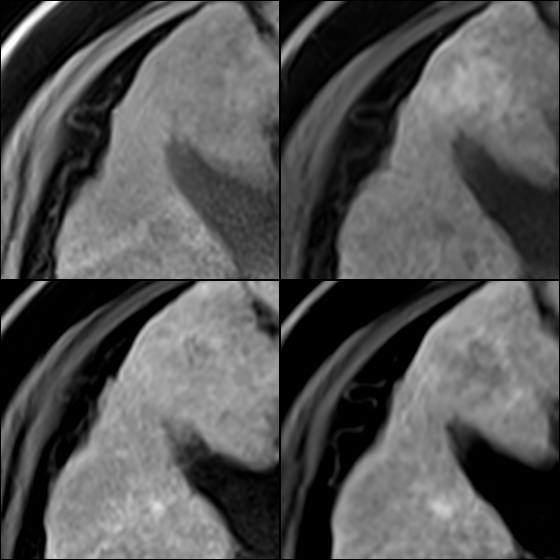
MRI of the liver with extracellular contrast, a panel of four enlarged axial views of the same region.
Top row, left to right: pre-contrast T1; arterial phase. Bottom row: portal venous phase; delayed phase.
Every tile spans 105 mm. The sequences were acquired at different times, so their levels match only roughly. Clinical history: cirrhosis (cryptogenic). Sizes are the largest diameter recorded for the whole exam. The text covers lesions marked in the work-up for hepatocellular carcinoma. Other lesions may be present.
A mass of 45 mm in segment 4 is seen. It is hyperenhancing in the arterial phase. It is about isointense to the liver in the portal venous phase and shows no capsule. It shows subtle washout in the delayed phase. It cannot be told from the liver on pre-contrast T1. LI-RADS category LR-5 (definitely HCC). HCC by imaging criteria.